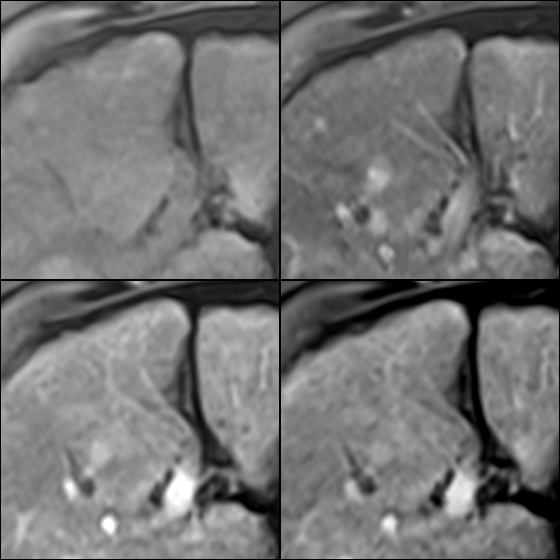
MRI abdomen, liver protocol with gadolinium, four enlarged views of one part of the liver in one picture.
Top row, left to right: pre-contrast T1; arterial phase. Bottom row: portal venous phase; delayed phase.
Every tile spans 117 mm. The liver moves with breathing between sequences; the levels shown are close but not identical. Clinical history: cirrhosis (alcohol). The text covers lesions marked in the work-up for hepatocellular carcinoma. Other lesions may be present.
FINDINGS: This image shows a 1.5 cm nodule in segment IV. It enhances more than the liver in the arterial phase. It stays brighter than the liver in the portal venous phase (no washout) and shows no capsule. It is brighter than the liver in the delayed phase. It cannot be told from the liver on pre-contrast T1. The radiologist also recorded washout in the delayed phase, which is hard to see on these views. These views pass off its widest part.
Summary: Nodule of 1.5 cm in segment IV. LR-4, probably HCC. The major features alone would give LR-5; the radiologist chose one step lower. Recorded as a presumed dysplastic nodule; not diagnosed as HCC. Also in view: a nodule of 1.4 cm in segment V (LR-5, HCC by imaging).